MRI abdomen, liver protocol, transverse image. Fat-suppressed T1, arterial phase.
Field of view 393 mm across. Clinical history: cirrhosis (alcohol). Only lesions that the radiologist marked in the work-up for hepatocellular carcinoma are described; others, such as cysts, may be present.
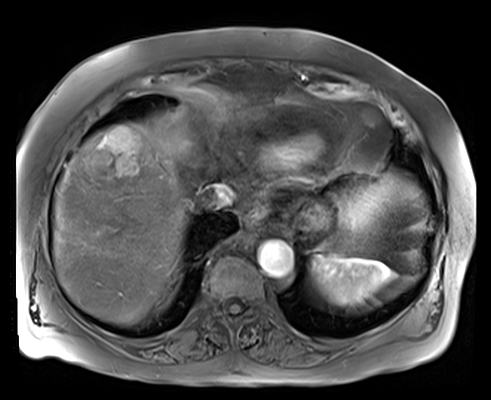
Reading: This image shows a 5.7 cm mass in segment VIII. It is hyperenhancing in the arterial phase.
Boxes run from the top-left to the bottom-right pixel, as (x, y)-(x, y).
Bounding box of the mass: (83, 126)-(143, 180).
Conclusion: Reading of the full exam: LR-5 (definitely HCC). HCC by imaging criteria.